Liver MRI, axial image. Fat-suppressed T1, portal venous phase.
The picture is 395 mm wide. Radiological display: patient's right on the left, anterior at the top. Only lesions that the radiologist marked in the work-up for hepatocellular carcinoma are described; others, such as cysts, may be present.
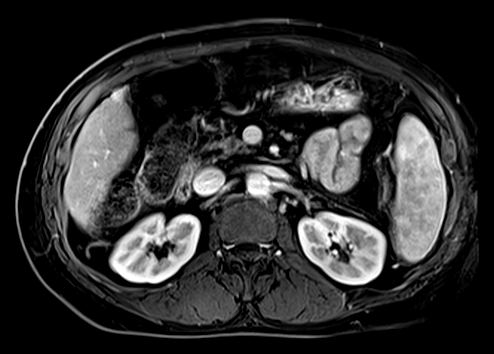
A 12 mm segment V lesion is seen. It is brighter than the liver in the portal venous phase and shows no capsule. The radiologist also recorded washout in the portal venous phase, which is hard to see on this image. With all sequences, the radiologist's category is LI-RADS LR-5. HCC by imaging criteria.